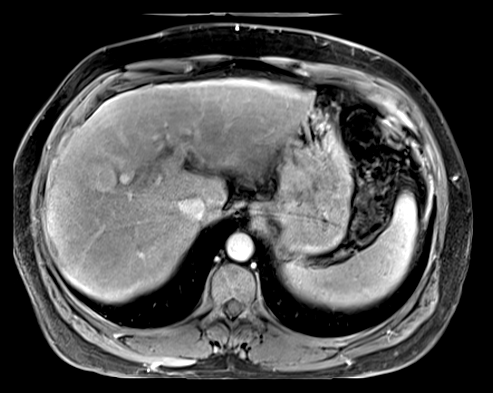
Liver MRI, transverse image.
T1 fat-sat after contrast, portal venous phase.
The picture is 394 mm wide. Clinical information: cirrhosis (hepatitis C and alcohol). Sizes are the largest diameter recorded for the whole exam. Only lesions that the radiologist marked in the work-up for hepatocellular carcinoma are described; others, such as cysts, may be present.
{"findings": "Segment VIII lesion. It has nearly the same signal as the liver in the portal venous phase. An enhancing capsule in the portal venous phase was recorded for this lesion. Washout in the portal venous phase was recorded for this lesion and is subtle at most on this image.", "impression": "Reading of the full exam: LI-RADS LR-5. Diagnosed as hepatocellular carcinoma on imaging."}